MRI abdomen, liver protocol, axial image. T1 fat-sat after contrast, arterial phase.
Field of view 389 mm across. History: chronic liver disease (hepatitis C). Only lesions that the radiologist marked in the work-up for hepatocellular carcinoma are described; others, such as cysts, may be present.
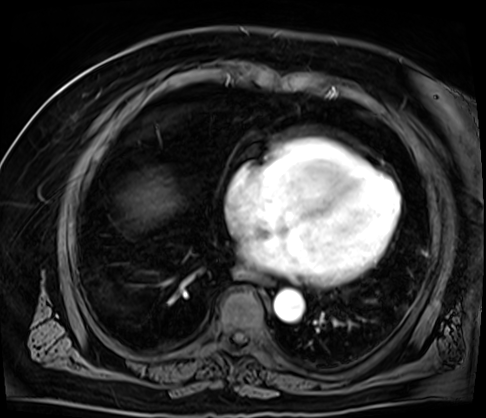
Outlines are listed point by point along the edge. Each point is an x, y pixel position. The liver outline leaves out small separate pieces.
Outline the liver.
The outline of the liver runs through (146, 172) (155, 172) (162, 175) (180, 187) (182, 189) (182, 199) (179, 207) (169, 215) (160, 220) (136, 226) (124, 220) (119, 199) (125, 187).